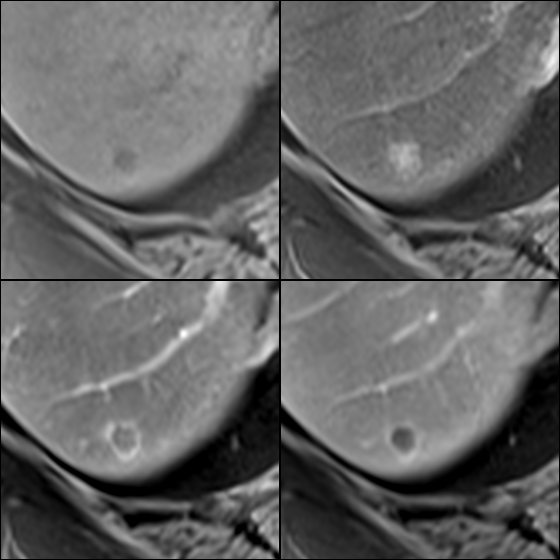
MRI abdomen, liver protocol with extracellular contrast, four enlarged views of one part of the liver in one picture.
Tiles from left to right. Upper row: pre-contrast T1; arterial phase. Lower row: portal venous phase; delayed phase.
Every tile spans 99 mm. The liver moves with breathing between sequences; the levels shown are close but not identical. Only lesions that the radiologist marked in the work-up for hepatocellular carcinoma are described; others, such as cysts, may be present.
There is a 16 mm segment 7 observation. It is visible on pre-contrast T1. It shows arterial phase hyperenhancement. It has nearly the same signal as the liver in the portal venous phase and is bordered by an enhancing capsule. It washes out in the delayed phase.
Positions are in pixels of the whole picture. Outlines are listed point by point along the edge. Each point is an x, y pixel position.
On the arterial phase tile, the outline of the observation runs through 394,142 415,142 419,146 419,170 411,181 401,181 397,177 390,160. Major features: arterial phase hyperenhancement, washout and an enhancing capsule. Also recorded: fat in the lesion. LI-RADS LR-5. Diagnosed as hepatocellular carcinoma on imaging.